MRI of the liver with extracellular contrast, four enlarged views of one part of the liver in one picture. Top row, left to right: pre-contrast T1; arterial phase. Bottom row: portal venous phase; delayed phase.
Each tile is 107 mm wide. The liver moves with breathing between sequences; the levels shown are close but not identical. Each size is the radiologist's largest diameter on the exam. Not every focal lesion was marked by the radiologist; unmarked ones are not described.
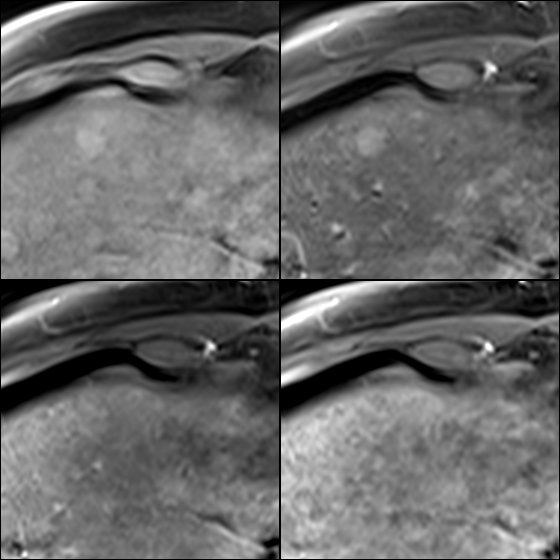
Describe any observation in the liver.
There is a 1.2 cm nodule in segment IV. It has high signal on pre-contrast T1. It shows arterial phase hyperenhancement. It has no correlate in the portal venous phase or in the delayed phase.
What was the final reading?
1.2 cm segment IV nodule. LI-RADS LR-3. The radiologist's working diagnosis was a dysplastic nodule.